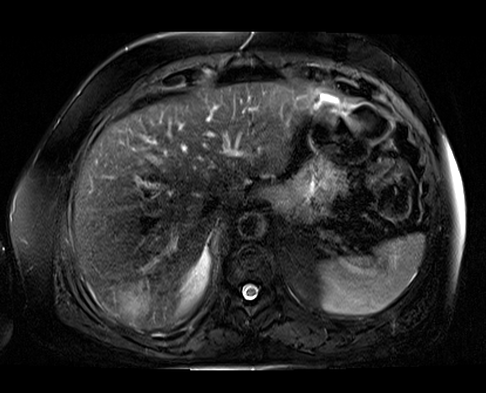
Hepatic MRI, axial slice.
T2 fat-sat.
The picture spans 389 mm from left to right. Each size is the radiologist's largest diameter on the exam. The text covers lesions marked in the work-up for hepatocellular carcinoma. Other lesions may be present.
Findings: A lesion of 50 mm in segments VI and VII is seen. It is mildly hyperintense on T2. This slice passes off its center.
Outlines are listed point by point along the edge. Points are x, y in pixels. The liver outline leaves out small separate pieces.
Outline of the lesion: 129,285 136,286 145,294 149,307 149,310 146,314 139,317 126,317 122,315 117,309 117,295 119,290.
Summary: Reading of the full exam: LR-5 (definitely HCC). Diagnosed as hepatocellular carcinoma on imaging.
The outline of the liver runs through 252,88 311,89 311,96 304,104 300,120 292,130 283,155 272,167 262,169 256,176 253,176 245,184 243,192 224,207 214,224 205,233 197,248 183,266 175,287 173,307 163,319 143,325 117,315 108,305 100,287 89,271 82,245 83,193 85,191 88,175 101,144 115,129 137,116 152,113 154,111 182,103 211,100 234,91.